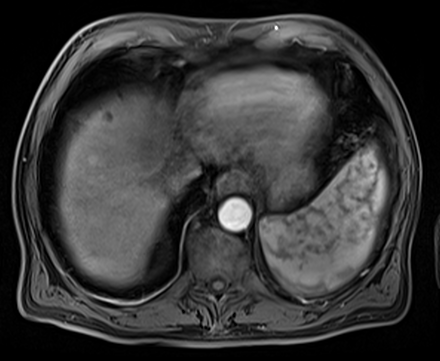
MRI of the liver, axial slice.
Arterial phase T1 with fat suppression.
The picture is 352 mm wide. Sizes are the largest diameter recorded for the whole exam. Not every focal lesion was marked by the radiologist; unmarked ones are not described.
Description: 9 mm segment 8 nodule. It is hyperenhancing in the arterial phase.
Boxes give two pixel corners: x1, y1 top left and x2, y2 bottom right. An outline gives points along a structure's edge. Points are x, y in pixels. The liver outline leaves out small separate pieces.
Outline of the nodule: 91,155 96,155 98,160 93,163 91,162.
Summary: With all sequences, the radiologist's category is LI-RADS category LR-4 (probably HCC). The radiologist's working diagnosis was a dysplastic nodule.
The liver lies within x1=65 y1=99 x2=168 y2=279.